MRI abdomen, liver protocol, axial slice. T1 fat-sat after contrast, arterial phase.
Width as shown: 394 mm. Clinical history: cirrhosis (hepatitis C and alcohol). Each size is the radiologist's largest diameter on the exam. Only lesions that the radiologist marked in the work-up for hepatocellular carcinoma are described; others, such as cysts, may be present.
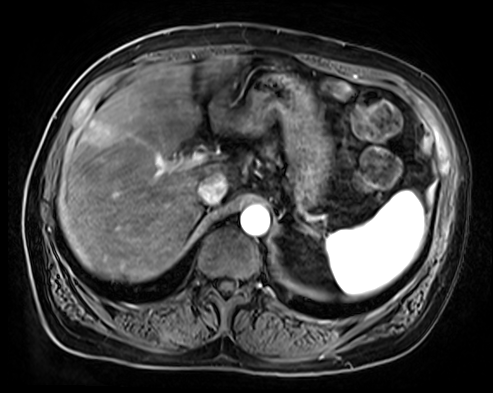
- Findings: Lesion of 35 mm in segment VIII. It shows arterial phase hyperenhancement. A 9 mm segment VIII lesion is seen. It is hyperenhancing in the arterial phase.
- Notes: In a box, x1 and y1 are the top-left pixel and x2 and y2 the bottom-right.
- Position: Bounding box of the 35 mm lesion in segment VIII: x1=83 y1=120 x2=115 y2=148. The 9 mm lesion in segment VIII lies within x1=112 y1=192 x2=119 y2=199.
- Impression: Whole exam. The 35 mm lesion in segment VIII: LR-5, biopsy-proven HCC. The 9 mm lesion in segment VIII: LR-4, presumed dysplastic nodule.